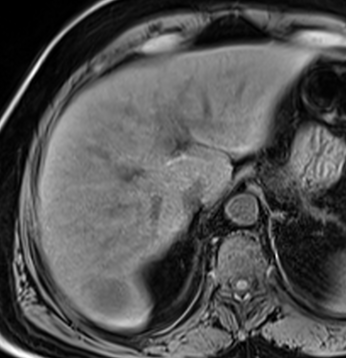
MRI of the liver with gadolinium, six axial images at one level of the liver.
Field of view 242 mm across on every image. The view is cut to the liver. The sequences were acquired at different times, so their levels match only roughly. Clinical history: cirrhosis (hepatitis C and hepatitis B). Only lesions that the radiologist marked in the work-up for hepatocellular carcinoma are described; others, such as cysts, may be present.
Image 1 of 6: Pre-contrast T1 with fat suppression. The 14 mm lesion in segment 1 is not visible on pre-contrast T1.
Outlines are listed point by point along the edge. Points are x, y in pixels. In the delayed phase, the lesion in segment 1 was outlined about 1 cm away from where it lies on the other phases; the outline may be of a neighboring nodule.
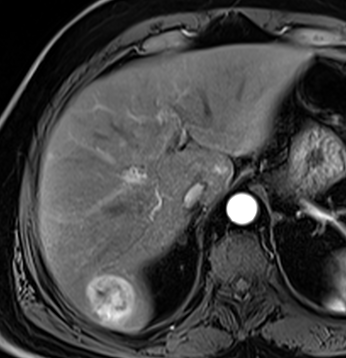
Image 2 of 6: Arterial phase T1 with fat suppression. The lesion in segment 1 enhances more than the liver in the arterial phase. The outline of the lesion in segment 1 runs through 217,160 223,160 229,166 229,172 226,175 221,175 215,171 215,162.
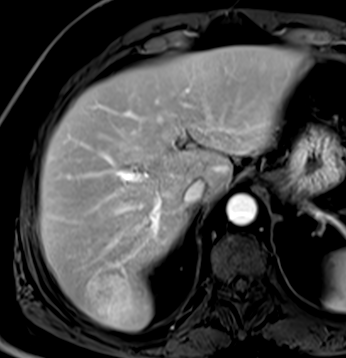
Image 3 of 6: T1 fat-sat after contrast, portal venous phase. The lesion in segment 1 remains hyperintense to the liver in the portal venous phase without washout and shows no capsule. Outline of the lesion in segment 1: 213,167 225,167 225,173 213,171.
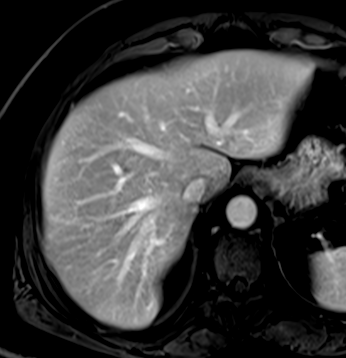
Image 4 of 6: T1 fat-sat after contrast, delayed phase. The lesion in segment 1 is about isointense to the liver in the delayed phase. The outline of the lesion in segment 1 runs through 214,171 220,171 223,175 216,176 213,173.
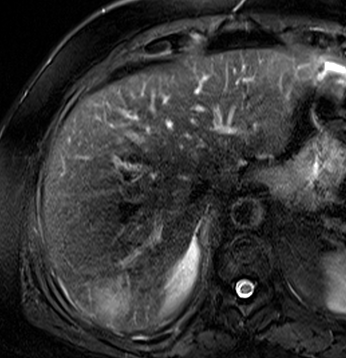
Image 5 of 6: T2 with fat suppression. The lesion in segment 1 cannot be told from the liver on T2.
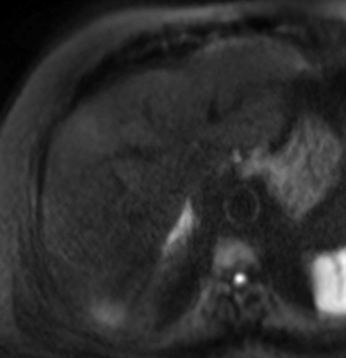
Image 6 of 6: Diffusion-weighted, high b-value, b600. The lesion in segment 1 has high signal on high b-value diffusion. Outline of the lesion in segment 1: 221,162 227,164 224,173 219,173 217,171.
Description: These views pass off its widest part.
Summary: Lesion of 14 mm in segment 1. Major features: arterial phase hyperenhancement and washout. LI-RADS LR-5. HCC by imaging criteria. Also in view: a lesion of 50 mm in segments 6 and 7 (LR-5, HCC by imaging).